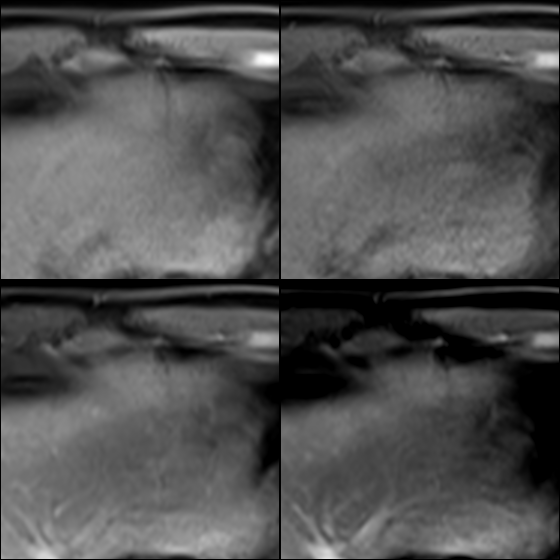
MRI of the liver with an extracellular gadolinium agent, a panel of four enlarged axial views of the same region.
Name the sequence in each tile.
Tiles from left to right. Upper row: pre-contrast T1; arterial phase. Lower row: portal venous phase; delayed phase.
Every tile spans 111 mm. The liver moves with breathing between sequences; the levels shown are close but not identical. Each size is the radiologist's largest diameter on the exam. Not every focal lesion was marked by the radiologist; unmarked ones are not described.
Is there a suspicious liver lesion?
No HCC was found on this exam. Known cirrhosis.